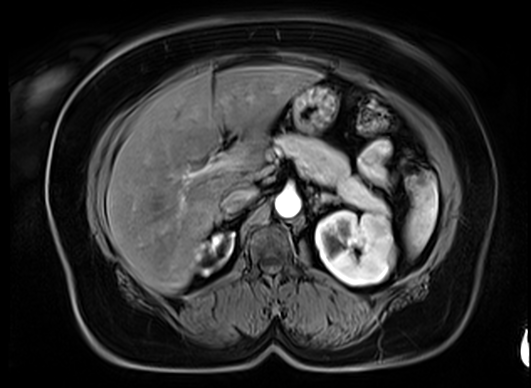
MRI of the liver, axial image.
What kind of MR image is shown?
Fat-suppressed T1, arterial phase.
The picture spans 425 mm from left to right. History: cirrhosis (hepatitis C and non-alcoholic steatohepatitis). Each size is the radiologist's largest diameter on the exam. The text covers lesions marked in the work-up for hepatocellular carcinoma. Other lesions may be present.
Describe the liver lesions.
A 30 mm lesion in segment 7 is seen. It is hyperenhancing in the arterial phase.
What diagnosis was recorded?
On the whole exam it was read as LR-5 (definitely HCC). Biopsy: well differentiated hepatocellular carcinoma.